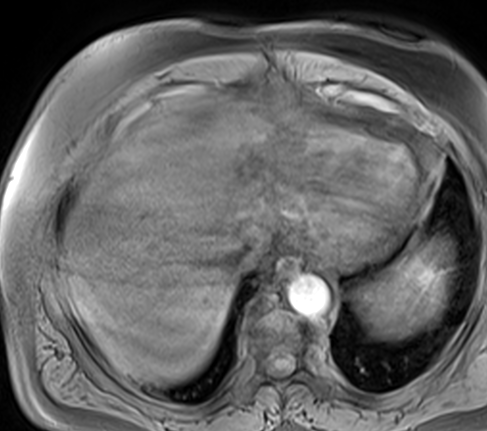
MRI abdomen, liver protocol with extracellular contrast, one level of the liver on six sequences.
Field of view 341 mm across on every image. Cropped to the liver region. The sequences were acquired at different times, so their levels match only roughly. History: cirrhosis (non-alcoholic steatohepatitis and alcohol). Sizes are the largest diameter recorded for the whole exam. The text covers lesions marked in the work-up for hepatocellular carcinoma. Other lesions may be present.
(1/6) Pre-contrast T1 with fat suppression.
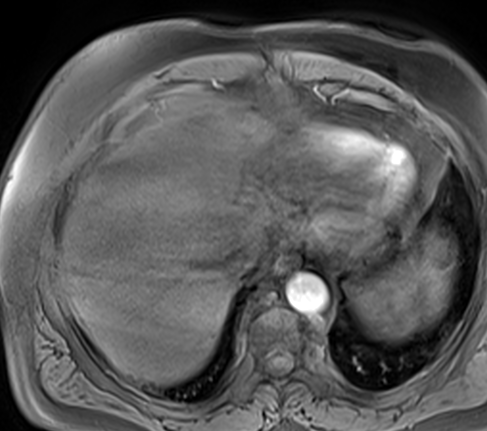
(2/6) Fat-suppressed T1, arterial phase.
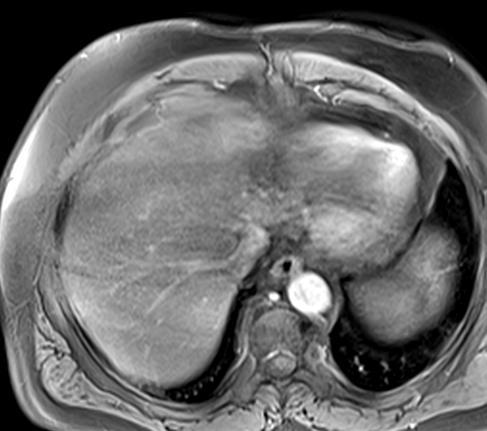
(3/6) T1 fat-sat after contrast, portal venous phase.
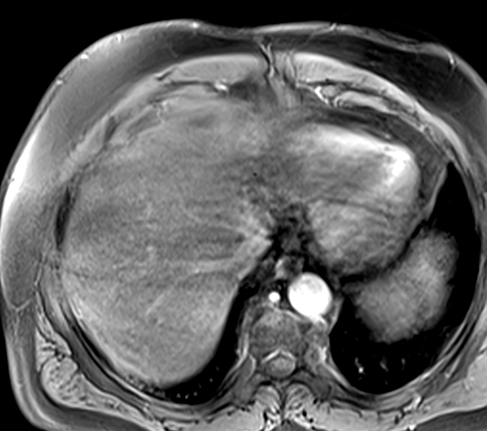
(4/6) Fat-suppressed T1, delayed phase.
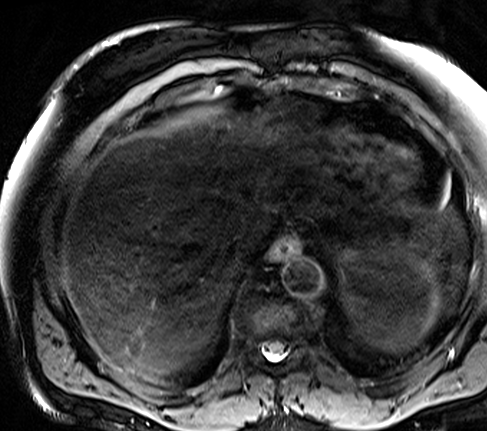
(5/6) T2, fat suppression incomplete.
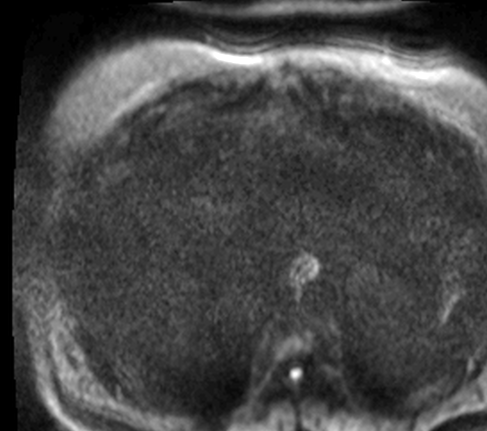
(6/6) Diffusion-weighted, high b-value (b = 600 s/mm²).
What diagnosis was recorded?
No hepatocellular carcinoma was diagnosed in this patient.